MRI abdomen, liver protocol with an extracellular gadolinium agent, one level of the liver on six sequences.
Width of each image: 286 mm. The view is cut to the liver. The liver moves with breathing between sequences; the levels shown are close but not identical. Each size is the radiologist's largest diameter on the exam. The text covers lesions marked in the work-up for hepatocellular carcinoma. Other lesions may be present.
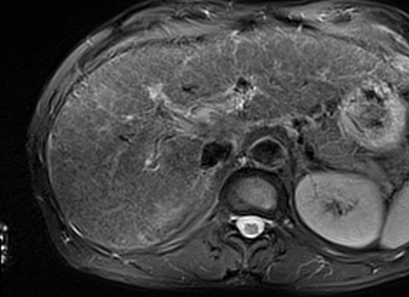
(1/6) Fat-suppressed T2. A 22 mm segment 5 lesion is mildly hyperintense on T2.
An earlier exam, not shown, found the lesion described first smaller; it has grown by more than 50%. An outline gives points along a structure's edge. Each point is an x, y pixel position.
The outline of the lesion runs through 101,85 104,85 113,91 112,105 115,108 111,112 106,112 99,107 94,100 92,100 92,96.
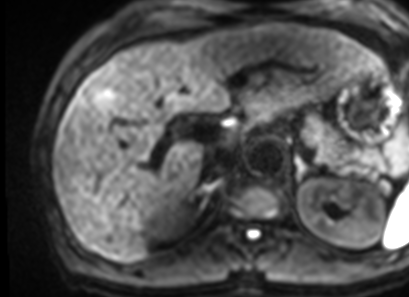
(2/6) DWI at high b-value (b = 800). The lesion is brighter than the liver on high b-value diffusion. The outline of the lesion runs through 105,90 111,90 114,93 114,104 107,113 101,113 94,99 99,92.
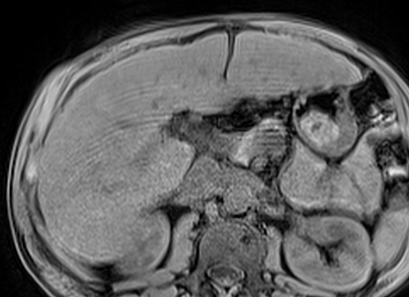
(3/6) Unenhanced T1 fat-sat. The lesion has no correlate on pre-contrast T1.
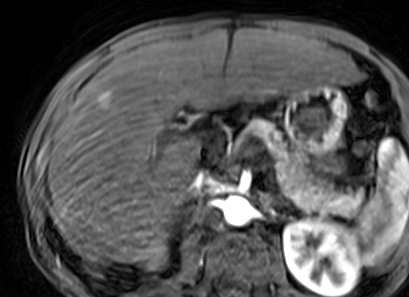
(4/6) Arterial phase T1 with fat suppression. The lesion shows arterial phase hyperenhancement. The outline of the lesion runs through 109,90 112,92 114,98 110,103 109,110 103,110 98,103 98,98.
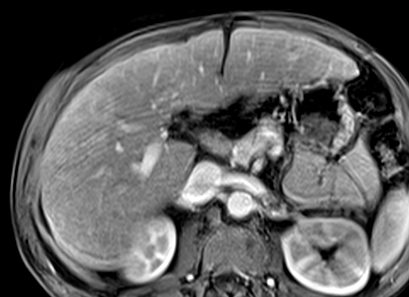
(5/6) T1 fat-sat after contrast, portal venous phase. The lesion is about isointense to the liver in the portal venous phase and is bordered by an enhancing capsule. The outline of the lesion runs through 99,94 105,94 109,98 108,113 105,116 105,120 98,120 93,115 93,104.
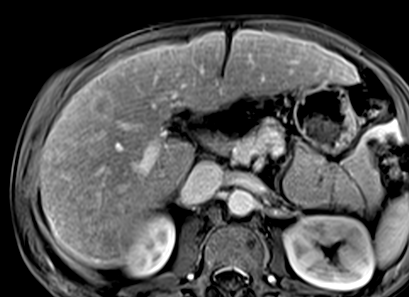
(6/6) Fat-suppressed T1, delayed phase. The lesion is partly darker than the liver in the delayed phase (subtle washout) and has an enhancing capsule. The outline of the lesion runs through 97,93 104,93 109,96 112,113 110,119 103,120 93,111 93,103.
LI-RADS category LR-5 (definitely HCC). Tissue diagnosis: poorly differentiated HCC.